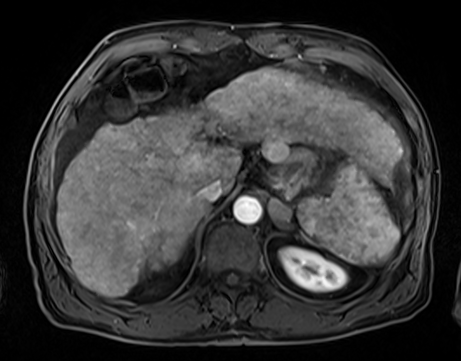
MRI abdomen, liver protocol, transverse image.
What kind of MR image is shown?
Fat-suppressed T1, arterial phase.
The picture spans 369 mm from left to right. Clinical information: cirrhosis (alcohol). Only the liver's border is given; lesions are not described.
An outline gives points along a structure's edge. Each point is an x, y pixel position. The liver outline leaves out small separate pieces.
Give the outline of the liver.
Liver outline: (264, 69) (301, 75) (340, 91) (384, 119) (401, 147) (390, 183) (383, 182) (342, 146) (276, 137) (244, 142) (221, 137) (223, 148) (235, 152) (238, 158) (231, 184) (226, 190) (224, 179) (219, 175) (192, 193) (205, 206) (182, 241) (176, 257) (146, 262) (140, 268) (135, 282) (121, 293) (109, 294) (86, 285) (78, 275) (75, 260) (63, 241) (59, 224) (62, 183) (68, 168) (77, 157) (94, 142) (106, 126) (121, 127) (132, 121) (169, 114) (206, 116) (211, 96).